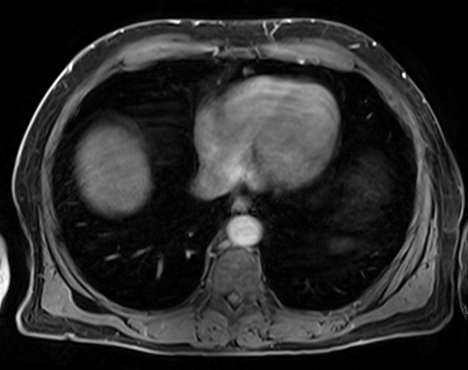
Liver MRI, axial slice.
Fat-suppressed T1, arterial phase.
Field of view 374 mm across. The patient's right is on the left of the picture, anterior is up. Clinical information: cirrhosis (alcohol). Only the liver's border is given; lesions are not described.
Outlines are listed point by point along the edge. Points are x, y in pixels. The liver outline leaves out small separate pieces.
Liver outline: 103,120 123,122 134,133 140,142 148,161 147,191 143,198 134,207 124,213 105,213 94,207 83,192 76,175 76,156 90,131 95,125.